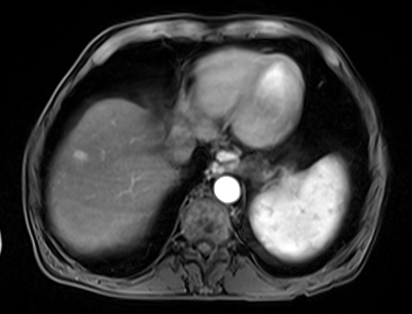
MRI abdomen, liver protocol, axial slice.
Arterial phase T1 with fat suppression.
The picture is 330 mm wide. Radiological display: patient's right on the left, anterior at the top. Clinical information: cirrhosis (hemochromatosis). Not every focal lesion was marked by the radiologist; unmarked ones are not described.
This image shows a lesion of 12 mm in segment VII. It is hyperenhancing in the arterial phase.
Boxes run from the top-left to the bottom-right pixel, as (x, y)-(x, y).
The lesion lies within (74, 151)-(88, 160). With all sequences, the radiologist's category is LR-4 (probably HCC). Recorded as a presumed dysplastic nodule; not diagnosed as HCC.